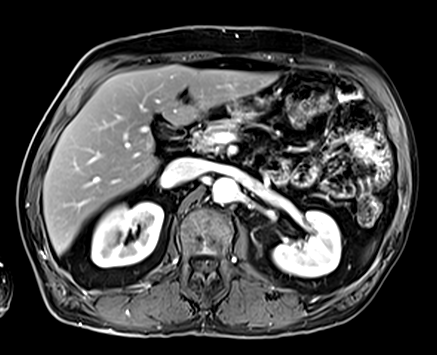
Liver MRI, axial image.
Portal venous phase T1 with fat suppression.
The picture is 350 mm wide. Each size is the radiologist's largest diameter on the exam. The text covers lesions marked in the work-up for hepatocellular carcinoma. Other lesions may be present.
Impression: This patient had no HCC. No cirrhosis was recorded.
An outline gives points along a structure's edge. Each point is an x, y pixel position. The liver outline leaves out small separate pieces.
The outline of the liver runs through 169,66 179,66 190,72 234,72 236,74 254,75 256,77 274,77 258,89 242,95 233,96 207,107 196,117 190,120 175,123 160,111 154,111 147,120 147,127 153,139 151,156 159,160 157,162 157,166 146,177 140,179 121,193 103,199 89,213 70,247 62,254 58,254 50,236 44,213 44,187 54,154 63,135 68,127 74,123 92,97 109,80 119,75 154,71 156,69 167,68.